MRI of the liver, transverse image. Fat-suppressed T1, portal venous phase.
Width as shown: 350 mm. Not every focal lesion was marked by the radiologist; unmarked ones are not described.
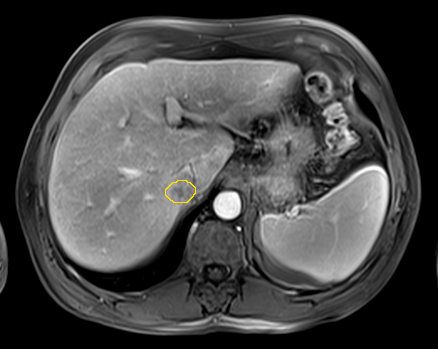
This image shows a lesion of 32 mm in segment 7. It shows washout in the portal venous phase. It is cut away from its widest part here. The radiologist also recorded an enhancing capsule in the portal venous phase.
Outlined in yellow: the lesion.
With all sequences, the radiologist's category is LI-RADS LR-5. Biopsy: moderately differentiated hepatocellular carcinoma.